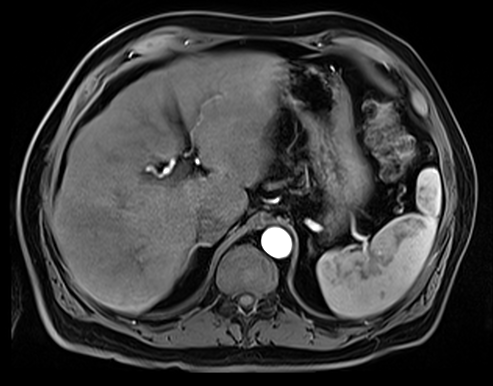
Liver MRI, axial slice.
T1 fat-sat after contrast, arterial phase.
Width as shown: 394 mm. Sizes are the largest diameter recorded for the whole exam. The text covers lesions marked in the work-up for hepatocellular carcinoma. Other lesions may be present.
Conclusion: This patient had no HCC. Background: cirrhosis.